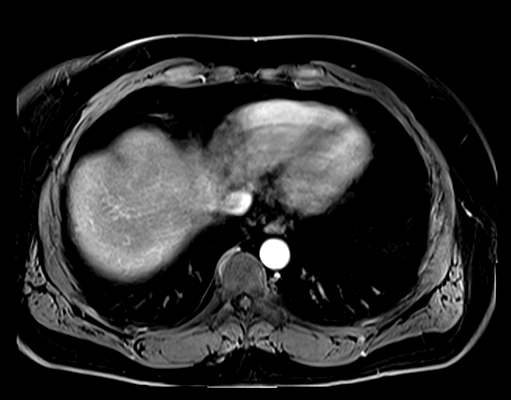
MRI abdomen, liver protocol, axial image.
T1 fat-sat after contrast, portal venous phase.
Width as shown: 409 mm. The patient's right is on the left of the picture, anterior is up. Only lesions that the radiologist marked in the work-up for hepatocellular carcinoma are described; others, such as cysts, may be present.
No HCC was found on this exam. No cirrhosis was recorded.
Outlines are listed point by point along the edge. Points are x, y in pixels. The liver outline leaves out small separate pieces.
Liver outline: 138,129 151,129 160,132 187,151 204,152 214,157 228,178 228,190 212,211 211,220 197,226 187,239 170,256 159,262 150,270 137,276 104,275 94,269 85,257 77,237 70,206 73,177 77,167 85,157 101,154 103,152 111,152 127,134.